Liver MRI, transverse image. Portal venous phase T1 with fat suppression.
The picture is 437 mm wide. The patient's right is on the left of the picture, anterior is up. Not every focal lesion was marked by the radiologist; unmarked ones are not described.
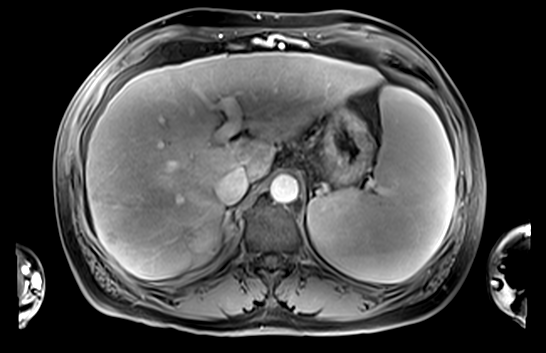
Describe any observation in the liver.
A nodule of 13 mm in segment VII is seen. It is about isointense to the liver in the portal venous phase and has an enhancing capsule. Washout in the portal venous phase was recorded for this lesion and is subtle at most on this image.
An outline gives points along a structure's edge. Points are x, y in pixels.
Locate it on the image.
The outline of the nodule runs through 109,232 113,232 118,235 118,241 115,244 109,244 106,241 106,235.
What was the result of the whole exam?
Reading of the full exam: LI-RADS category LR-5 (definitely HCC). Diagnosed as hepatocellular carcinoma on imaging.